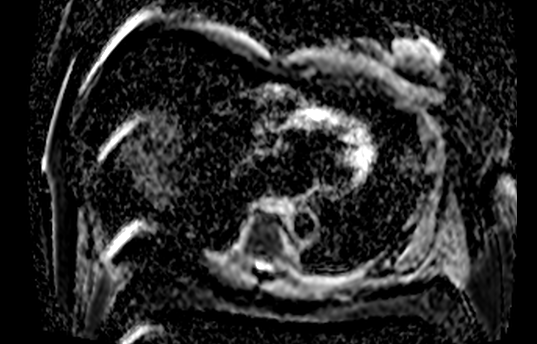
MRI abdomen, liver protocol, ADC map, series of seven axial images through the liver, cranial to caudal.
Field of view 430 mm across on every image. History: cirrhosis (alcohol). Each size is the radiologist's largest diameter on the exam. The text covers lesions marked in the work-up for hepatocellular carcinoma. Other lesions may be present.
Image 1 of 7
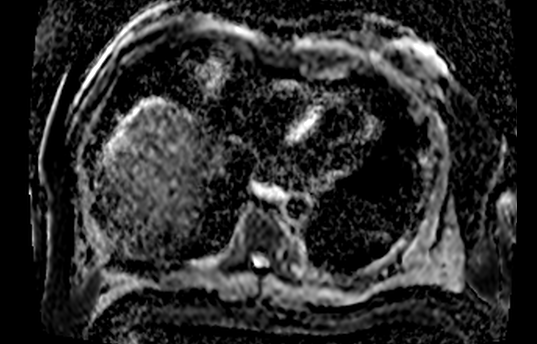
Image 2 of 7
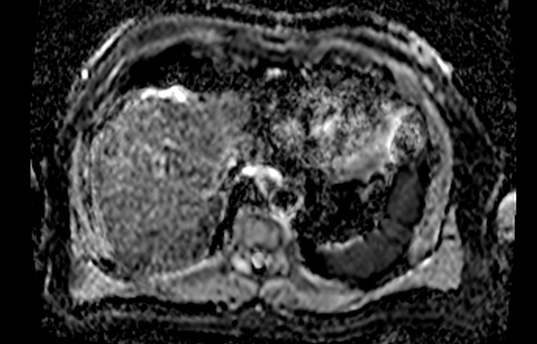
Image 3 of 7
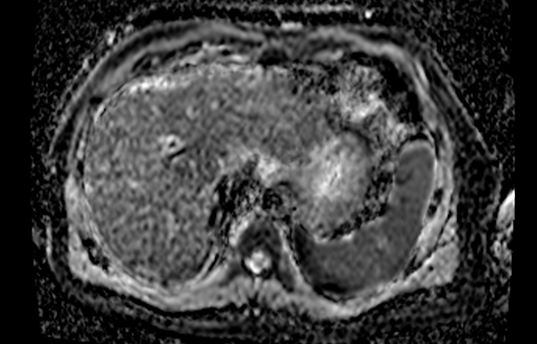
Image 4 of 7
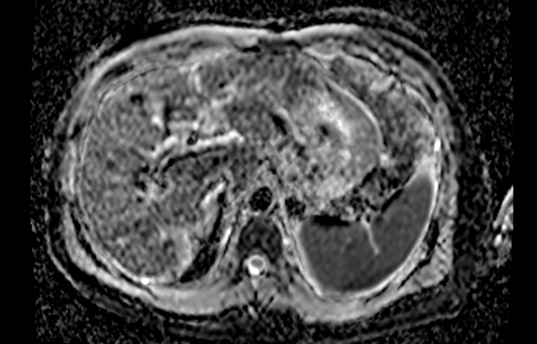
Image 5 of 7: A 34 mm segment 5 mass can be seen on the ADC map.
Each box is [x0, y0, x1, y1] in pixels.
Bounding box of the mass: [135, 167, 167, 194].
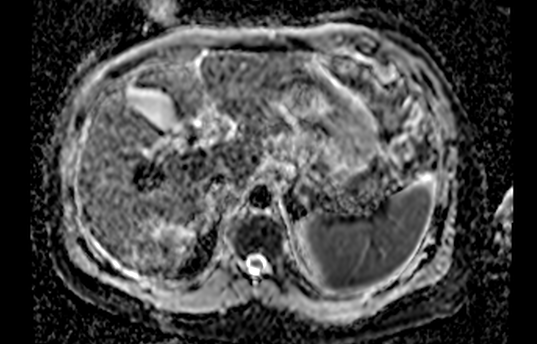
Image 6 of 7: The mass is seen again. Position of the mass: [134, 163, 164, 191].
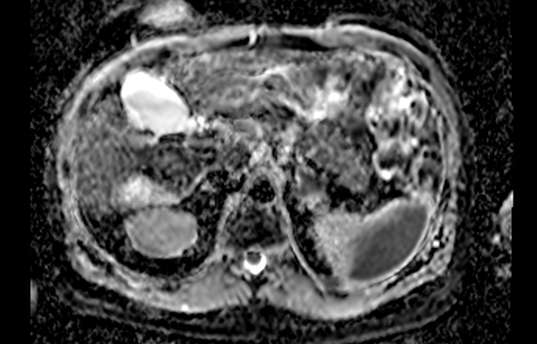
Image 7 of 7
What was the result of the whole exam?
Marked on the whole exam (one): 34 mm segment 5 mass, LR-5, biopsy-proven HCC. Single tumor, early stage by the Barcelona criteria. The radiologist recorded moderate cirrhotic distortion.